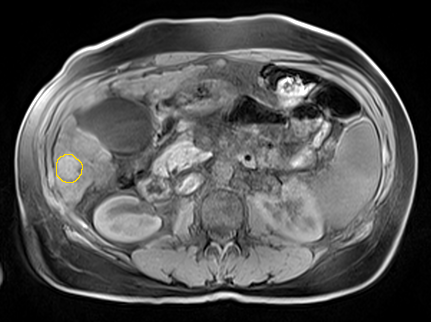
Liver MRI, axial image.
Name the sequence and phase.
Pre-contrast T1 with fat suppression.
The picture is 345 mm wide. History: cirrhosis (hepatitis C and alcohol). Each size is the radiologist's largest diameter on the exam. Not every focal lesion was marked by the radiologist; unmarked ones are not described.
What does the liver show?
There is an observation of 21 mm in segment VI. It has high signal on pre-contrast T1.
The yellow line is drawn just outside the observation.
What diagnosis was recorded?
With all sequences, the radiologist's category is LI-RADS LR-5. Diagnosed as hepatocellular carcinoma on imaging.